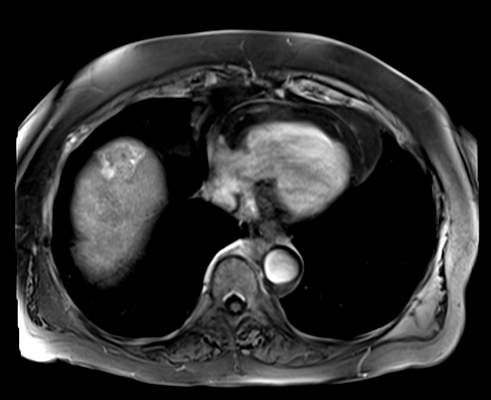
MRI abdomen, liver protocol, transverse image.
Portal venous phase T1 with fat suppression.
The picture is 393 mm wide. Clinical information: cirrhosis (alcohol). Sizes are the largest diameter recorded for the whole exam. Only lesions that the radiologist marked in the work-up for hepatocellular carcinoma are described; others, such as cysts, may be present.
- Findings: 57 mm segment 8 mass. It is about isointense to the liver in the portal venous phase. It is cut away from its widest part here. An enhancing capsule in the portal venous phase was recorded for this lesion. Washout in the portal venous phase was recorded for this lesion and is subtle at most on this image.
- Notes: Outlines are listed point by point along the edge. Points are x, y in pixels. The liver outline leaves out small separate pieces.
- Impression: With all sequences, the radiologist's category is LI-RADS LR-5. Diagnosed as hepatocellular carcinoma on imaging.
The liver's border passes through (111, 138) (128, 138) (134, 141) (140, 141) (156, 162) (173, 175) (173, 194) (165, 209) (162, 217) (162, 223) (138, 263) (124, 295) (110, 294) (98, 285) (94, 284) (83, 273) (74, 260) (74, 255) (70, 248) (70, 201) (74, 187) (80, 173) (86, 166) (86, 163) (96, 153) (96, 150) (105, 141).